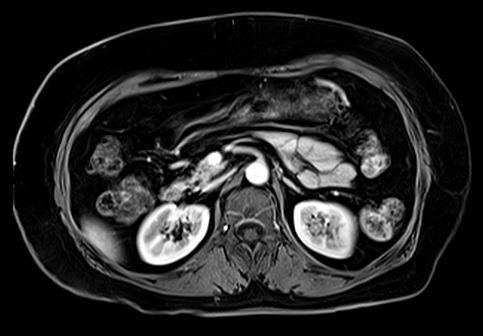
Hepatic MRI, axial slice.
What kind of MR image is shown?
Fat-suppressed T1, portal venous phase.
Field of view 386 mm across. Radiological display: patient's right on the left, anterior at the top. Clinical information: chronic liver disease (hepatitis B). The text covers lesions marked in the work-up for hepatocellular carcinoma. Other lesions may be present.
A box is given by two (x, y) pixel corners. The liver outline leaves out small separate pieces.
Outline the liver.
The liver lies within (84, 221)-(120, 261).